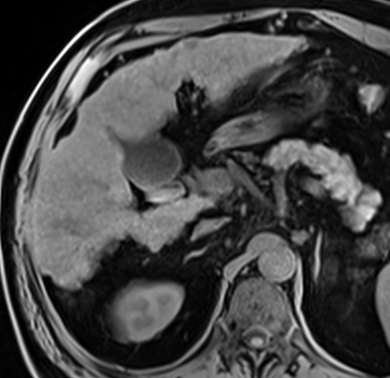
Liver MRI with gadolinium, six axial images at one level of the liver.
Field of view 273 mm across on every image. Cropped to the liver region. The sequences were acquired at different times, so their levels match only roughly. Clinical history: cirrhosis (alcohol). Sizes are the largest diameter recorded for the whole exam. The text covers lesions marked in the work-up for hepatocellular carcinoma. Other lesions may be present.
Image 1 of 6: Fat-suppressed T1 before contrast. The 48 mm segment V lesion cannot be told from the liver on pre-contrast T1.
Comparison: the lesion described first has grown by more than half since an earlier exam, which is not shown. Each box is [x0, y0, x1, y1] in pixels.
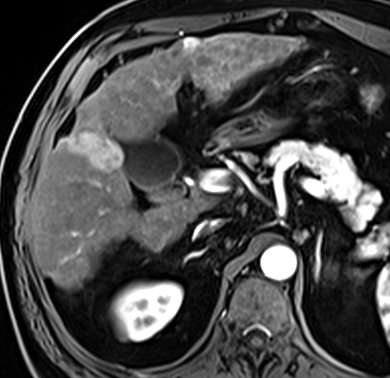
Image 2 of 6: T1 fat-sat after contrast, arterial phase. The lesion is hyperenhancing in the arterial phase. Bounding box of the lesion: [67, 132, 123, 171].
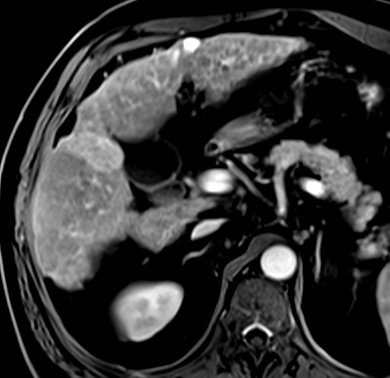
Image 3 of 6: Fat-suppressed T1, portal venous phase. The lesion is brighter than the liver in the portal venous phase. Bounding box of the lesion: [70, 132, 123, 169].
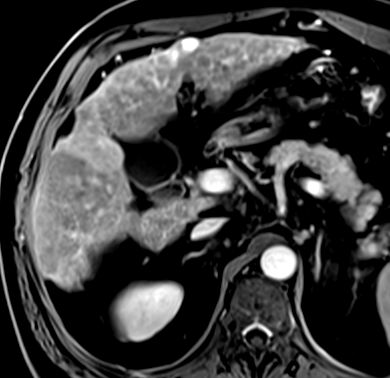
Image 4 of 6: T1 fat-sat after contrast, delayed phase. The lesion is brighter than the liver in the delayed phase. Bounding box of the lesion: [58, 136, 123, 171].
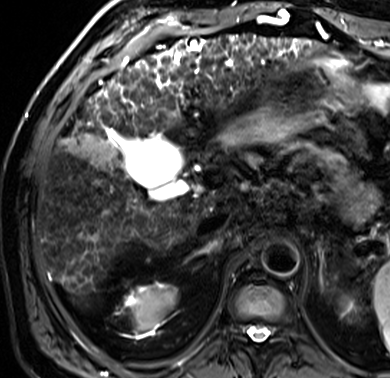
Image 5 of 6: T2 fat-sat. The lesion is hyperintense on T2. The lesion lies within [58, 134, 117, 170].
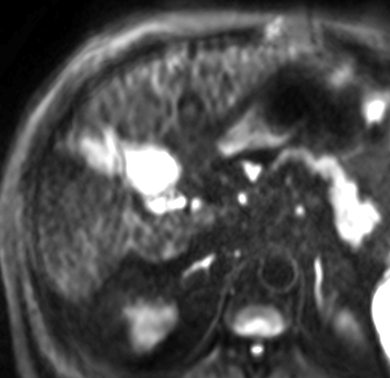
Image 6 of 6: Diffusion-weighted, high b-value, b600. The lesion is markedly hyperintense on high b-value diffusion. The lesion lies within [68, 125, 120, 176].
The radiologist also recorded an enhancing capsule. Washout was recorded for this lesion but is not obvious on these images. Major features: arterial phase hyperenhancement, washout, an enhancing capsule and threshold growth. LI-RADS LR-5. Tissue diagnosis: well differentiated HCC.